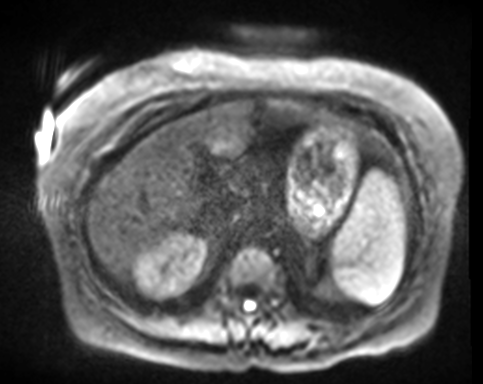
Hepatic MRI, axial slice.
DWI at high b-value (b = 800 s/mm²).
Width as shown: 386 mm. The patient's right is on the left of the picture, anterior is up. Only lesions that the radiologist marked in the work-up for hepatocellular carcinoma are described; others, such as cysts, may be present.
- Findings: An observation of 4.4 cm in segment IV is seen. It is mildly hyperintense on high b-value diffusion.